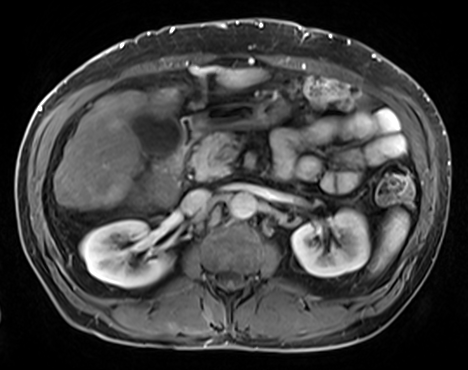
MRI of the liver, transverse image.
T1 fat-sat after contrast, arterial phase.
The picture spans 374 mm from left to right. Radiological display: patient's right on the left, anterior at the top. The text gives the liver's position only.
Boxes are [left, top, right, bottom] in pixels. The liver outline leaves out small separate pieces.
The liver lies within [56, 89, 179, 208]. A separate part of the liver in this plane: [220, 69, 266, 86].